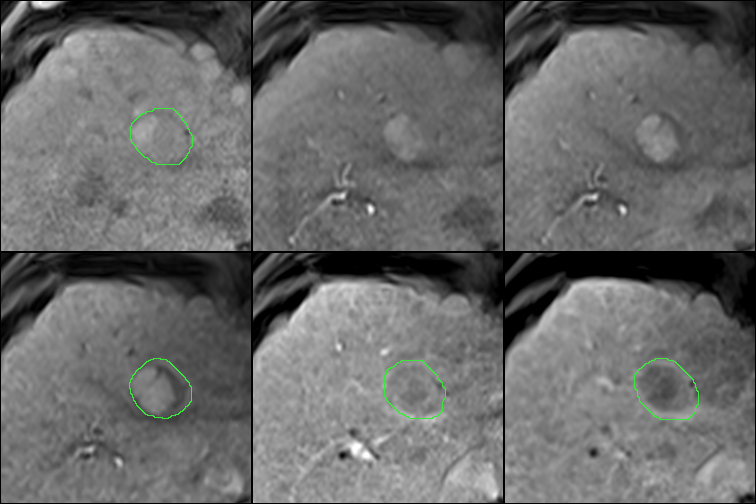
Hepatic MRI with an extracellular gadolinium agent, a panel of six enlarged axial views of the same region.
Top row, left to right: pre-contrast T1; first of three arterial acquisitions; arterial phase, second of three in one breath-hold. Bottom row: third of three arterial acquisitions; portal venous phase; delayed phase.
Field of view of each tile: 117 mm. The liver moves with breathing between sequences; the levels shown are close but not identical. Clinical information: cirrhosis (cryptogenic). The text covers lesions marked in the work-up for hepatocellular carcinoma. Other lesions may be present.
FINDINGS: A 3.1 cm segment IV lesion is seen. It has nearly the same signal as the liver on pre-contrast T1. It is hyperenhancing in the arterial phase. It washes out in the portal venous phase and has an enhancing capsule. It shows washout in the delayed phase.
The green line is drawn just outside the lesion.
Summary: 3.1 cm segment IV lesion. Major features: arterial phase hyperenhancement, washout and an enhancing capsule. Further features on the exam: fat in the lesion. LR-5 (definitely HCC). Diagnosed as hepatocellular carcinoma on imaging.